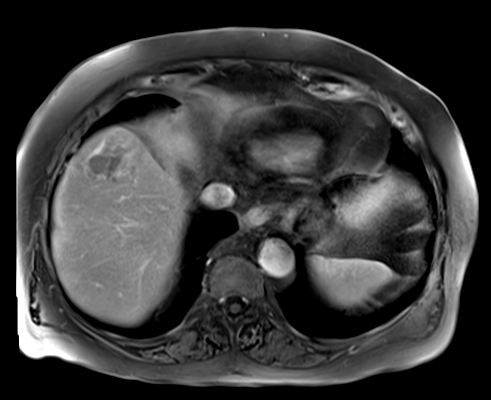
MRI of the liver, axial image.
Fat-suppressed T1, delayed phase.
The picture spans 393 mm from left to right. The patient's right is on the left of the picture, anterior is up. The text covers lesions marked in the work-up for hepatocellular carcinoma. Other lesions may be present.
Description: This image shows a 5.7 cm segment 8 lesion. It is darker than the liver in the delayed phase (washout) and has an enhancing capsule.
Impression: On the whole exam it was read as LR-5, definitely HCC. Diagnosed as hepatocellular carcinoma on imaging.